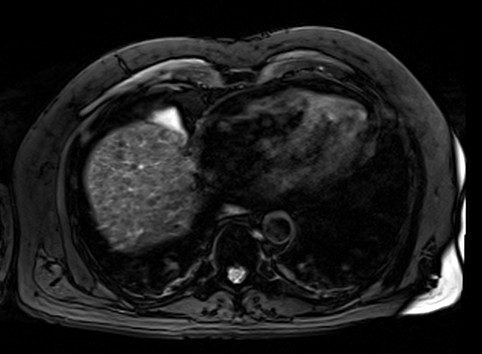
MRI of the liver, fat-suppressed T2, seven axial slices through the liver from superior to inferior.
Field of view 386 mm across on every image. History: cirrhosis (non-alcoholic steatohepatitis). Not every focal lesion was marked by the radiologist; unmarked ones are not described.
Image 1
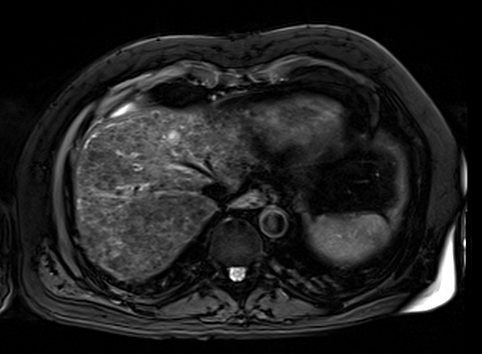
Image 2: A 1.2 cm observation in segment 4 has high signal on T2.
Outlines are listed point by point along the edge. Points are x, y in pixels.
The outline of the observation in segment 4 runs through (170, 131) (175, 131) (180, 134) (178, 141) (175, 144) (172, 144) (167, 139) (167, 135).
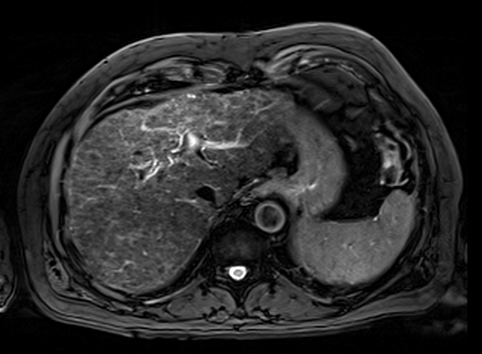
Image 3
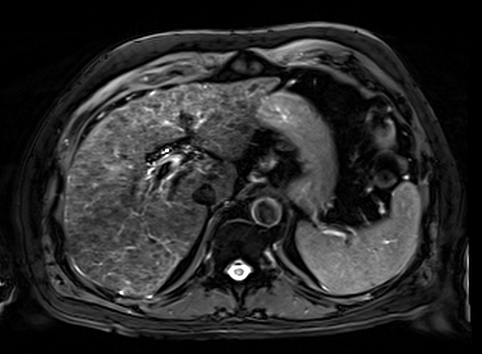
Image 4
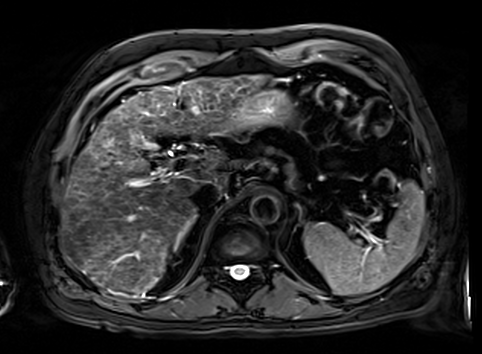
Image 5: A 1.0 cm segment 3 observation is brighter than the liver on T2. Outline of the observation in segment 3: (195, 105) (198, 107) (200, 112) (198, 115) (195, 115) (192, 112) (192, 107).
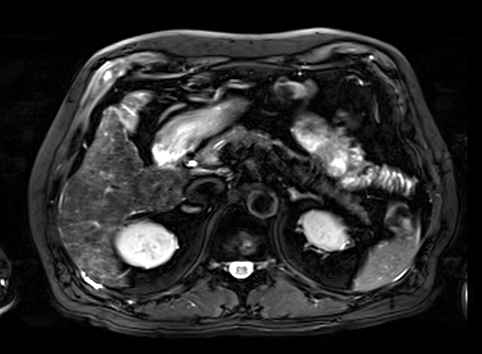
Image 6
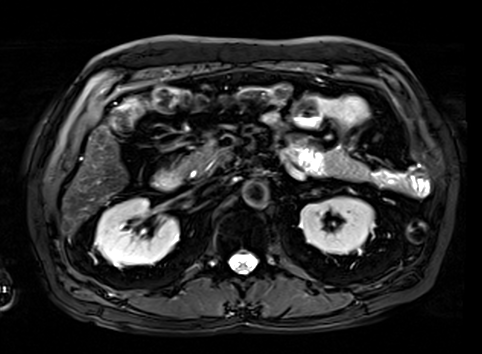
Image 7
The 9 mm observation in segment 8 has no correlate on T2. Three lesions marked on this exam: 1.2 cm segment 4 observation, LR-5, HCC by imaging; 9 mm observation in segment 8, LR-3, presumed dysplastic nodule; observation of 1.0 cm in segment 3, LR-5, HCC by imaging. Recorded pattern: multiple tumors; Barcelona criteria: early stage. Background liver as recorded for the exam: extensive cirrhotic distortion, a nodular contour and varices as a sign of portal hypertension.